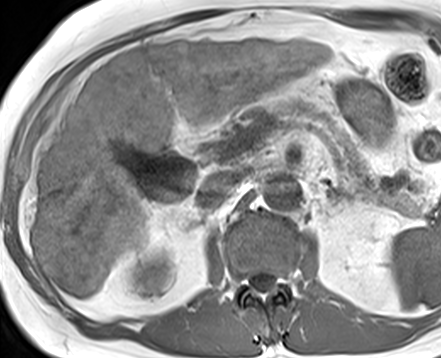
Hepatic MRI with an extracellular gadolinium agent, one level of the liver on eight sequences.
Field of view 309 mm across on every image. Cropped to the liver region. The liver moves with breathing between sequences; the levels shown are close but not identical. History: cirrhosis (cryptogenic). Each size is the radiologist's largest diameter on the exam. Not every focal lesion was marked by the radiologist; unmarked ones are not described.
(1/8) T1 in-phase.
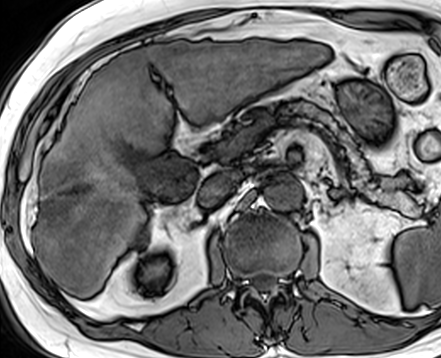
(2/8) Opposed-phase T1.
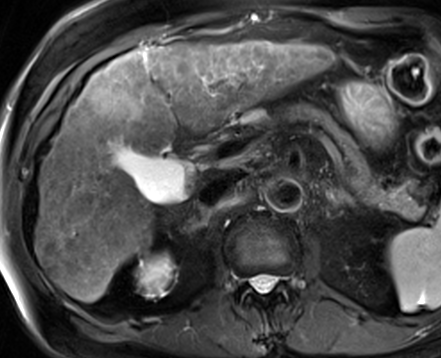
(3/8) T2 fat-sat.
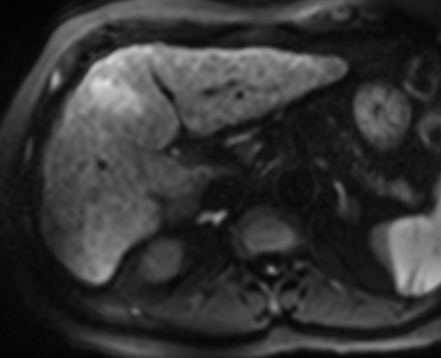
(4/8) DWI at high b-value (b = 800). A mass of 4.5 cm in segment IV is hyperintense on high b-value diffusion.
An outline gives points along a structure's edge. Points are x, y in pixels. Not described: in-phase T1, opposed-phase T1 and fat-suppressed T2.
The outline of the mass runs through 96,78 107,78 111,81 126,83 134,91 141,103 141,114 133,115 124,110 102,110 97,104 95,95 90,88.
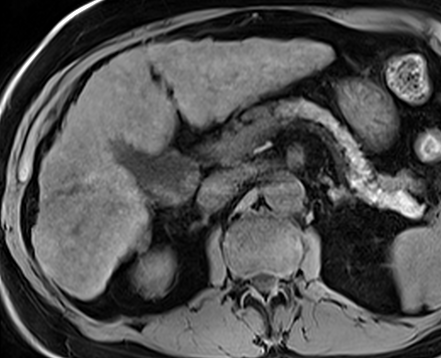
(5/8) Fat-suppressed T1 before contrast. The mass is not visible on pre-contrast T1.
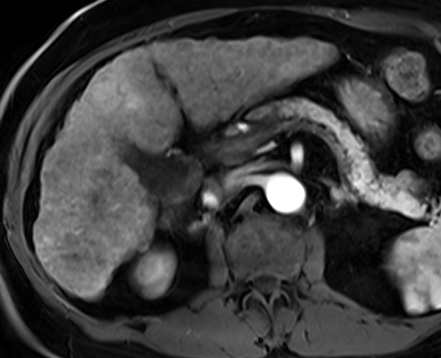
(6/8) T1 fat-sat after contrast, arterial phase. The mass is hyperenhancing in the arterial phase. Outline of the mass: 105,83 128,85 137,96 139,101 138,108 132,109 130,107 120,107 108,109 104,107 93,91 93,88 99,84.
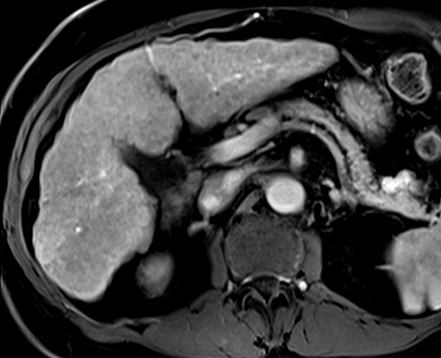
(7/8) T1 fat-sat after contrast, portal venous phase. The mass has nearly the same signal as the liver in the portal venous phase and has no enhancing capsule. Outline of the mass: 101,77 115,77 124,80 130,86 130,89 144,101 144,118 133,118 121,113 107,113 100,111 92,101 92,93 97,81.
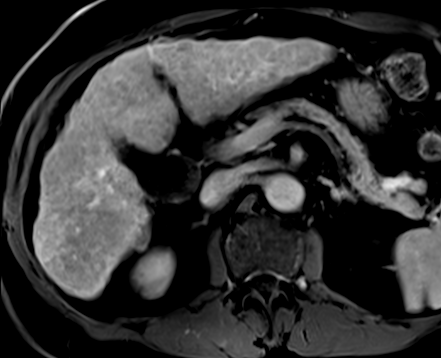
(8/8) T1 fat-sat after contrast, delayed phase. The mass shows subtle washout in the delayed phase. Outline of the mass: 105,75 115,79 125,79 137,94 137,101 125,110 111,110 102,106 94,93 94,82.
Conclusion: Mass of 4.5 cm in segment IV. Major features: arterial phase hyperenhancement and washout. LR-5, definitely HCC. HCC by imaging criteria.